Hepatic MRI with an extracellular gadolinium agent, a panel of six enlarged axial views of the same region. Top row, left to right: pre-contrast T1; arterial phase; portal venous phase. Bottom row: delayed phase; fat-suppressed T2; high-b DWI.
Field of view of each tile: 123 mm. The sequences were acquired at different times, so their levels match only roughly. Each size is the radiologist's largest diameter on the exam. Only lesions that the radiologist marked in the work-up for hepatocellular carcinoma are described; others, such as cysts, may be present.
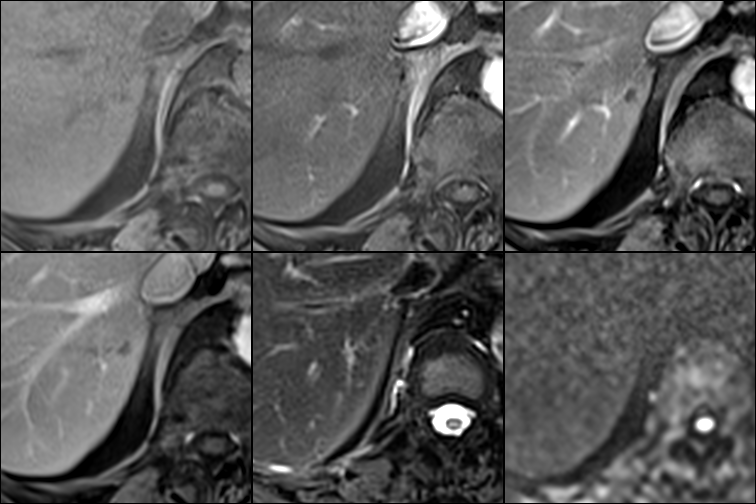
Reading: There is a 1.2 cm segment VI observation. It can be seen on pre-contrast T1. It has nearly the same signal as the liver in the arterial phase. It shows washout in the portal venous phase and is bordered by an enhancing capsule. It is darker than the liver in the delayed phase (washout). It is not visible on high b-value diffusion. The radiologist also recorded arterial phase hyperenhancement, which is hard to see on these views.
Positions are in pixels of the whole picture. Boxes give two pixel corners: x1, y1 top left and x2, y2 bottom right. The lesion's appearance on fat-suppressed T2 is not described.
On the portal venous phase tile, the observation in segment VI lies within x1=621 y1=85 x2=637 y2=104.
Conclusion: Observation of 1.2 cm in segment VI. Major features: arterial phase hyperenhancement, washout and an enhancing capsule. Further features on the exam: fat in the lesion. LI-RADS LR-5. HCC by imaging criteria. A further observation of 1.3 cm in segment VIII is also in view (LR-5, HCC by imaging).